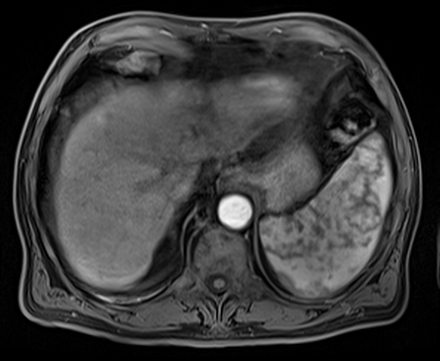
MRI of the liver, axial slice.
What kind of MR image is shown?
Arterial phase T1 with fat suppression.
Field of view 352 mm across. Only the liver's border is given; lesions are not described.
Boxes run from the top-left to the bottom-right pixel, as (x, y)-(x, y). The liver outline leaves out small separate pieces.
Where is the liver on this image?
Bounding box of the liver: (56, 88)-(242, 280).